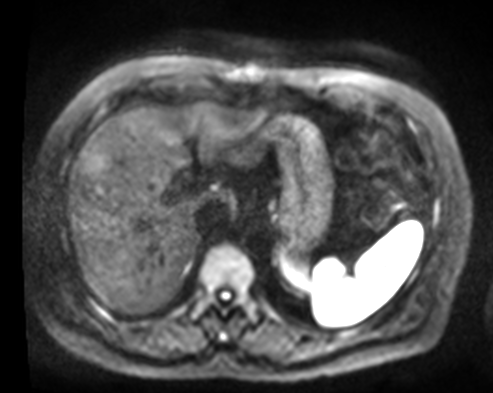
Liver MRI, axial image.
Diffusion-weighted, high b-value (b = 800 s/mm²).
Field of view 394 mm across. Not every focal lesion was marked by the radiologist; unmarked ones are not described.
FINDINGS: 3.5 cm lesion in segment 8. It is hyperintense on high b-value diffusion. This slice passes off its center.
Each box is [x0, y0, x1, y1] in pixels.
The lesion lies within [82, 152, 109, 173].
Summary: On the whole exam it was read as LI-RADS LR-5. Tissue diagnosis: well differentiated HCC.